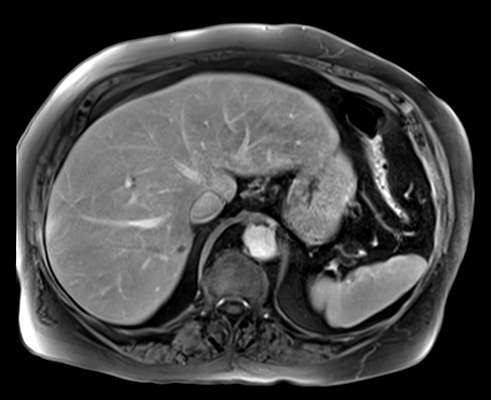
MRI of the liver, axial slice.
Fat-suppressed T1, delayed phase.
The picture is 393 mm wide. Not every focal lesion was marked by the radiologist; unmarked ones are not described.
Description: An observation of 1.3 cm in segment VIII is seen. It is partly darker than the liver in the delayed phase (subtle washout) and is bordered by an enhancing capsule. This slice passes off its center. 1.2 cm segment VI observation. It shows washout in the delayed phase. An enhancing capsule in the delayed phase was recorded for this lesion.
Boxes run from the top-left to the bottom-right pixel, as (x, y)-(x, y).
Position of the observation in segment VIII: (148, 185)-(158, 193). Bounding box of the observation in segment VI: (178, 245)-(185, 252).